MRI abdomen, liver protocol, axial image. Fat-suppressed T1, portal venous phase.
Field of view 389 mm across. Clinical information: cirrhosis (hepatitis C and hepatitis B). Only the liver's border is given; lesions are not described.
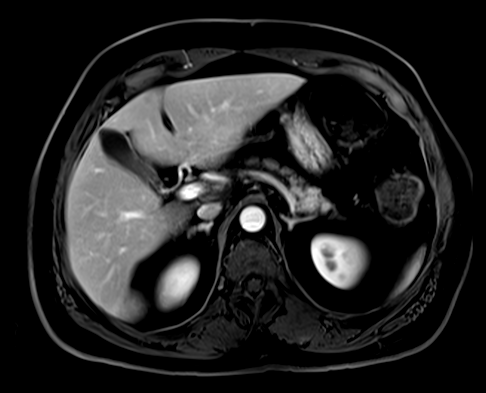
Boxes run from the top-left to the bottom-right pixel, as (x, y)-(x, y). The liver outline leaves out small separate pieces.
Bounding box of the liver: (69, 135)-(192, 321). Another part of it: (102, 74)-(300, 165).